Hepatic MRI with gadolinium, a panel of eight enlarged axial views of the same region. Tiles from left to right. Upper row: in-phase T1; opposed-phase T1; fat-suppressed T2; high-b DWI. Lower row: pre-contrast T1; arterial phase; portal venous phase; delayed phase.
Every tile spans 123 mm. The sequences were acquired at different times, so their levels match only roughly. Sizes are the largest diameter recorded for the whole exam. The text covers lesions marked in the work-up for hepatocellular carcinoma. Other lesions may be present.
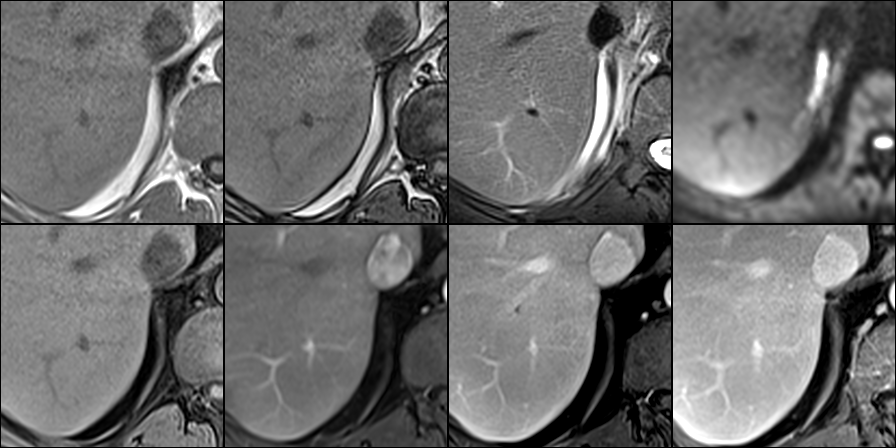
No HCC was found on this exam. Known cirrhosis.